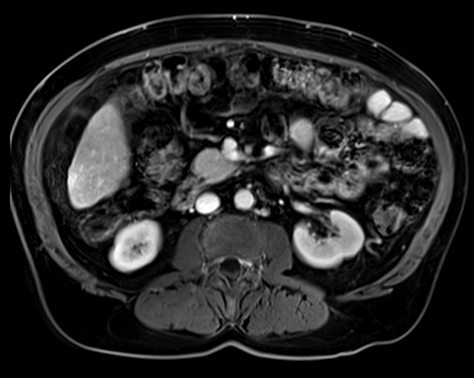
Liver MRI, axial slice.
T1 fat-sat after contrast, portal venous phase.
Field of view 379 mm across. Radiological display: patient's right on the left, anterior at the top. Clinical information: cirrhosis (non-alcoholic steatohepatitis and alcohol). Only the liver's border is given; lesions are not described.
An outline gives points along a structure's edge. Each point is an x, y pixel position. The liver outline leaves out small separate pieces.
The outline of the liver runs through (108, 107) (116, 112) (119, 120) (120, 133) (125, 140) (126, 147) (125, 163) (114, 181) (114, 184) (108, 190) (105, 190) (83, 205) (78, 205) (75, 202) (69, 187) (71, 167) (86, 139) (93, 120) (104, 108).